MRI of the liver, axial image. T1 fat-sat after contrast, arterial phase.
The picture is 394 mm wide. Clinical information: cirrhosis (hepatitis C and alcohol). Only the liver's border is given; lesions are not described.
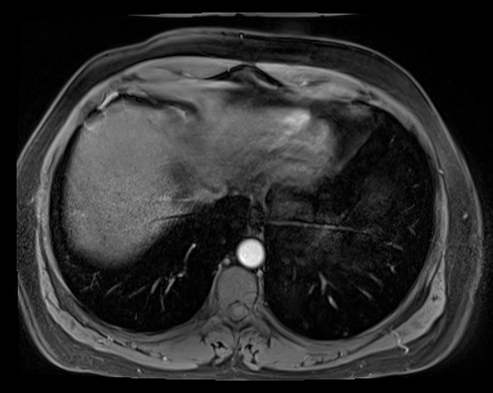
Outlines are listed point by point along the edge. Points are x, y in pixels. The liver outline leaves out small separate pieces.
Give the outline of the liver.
The liver's border passes through (117, 104) (175, 105) (195, 108) (210, 154) (201, 179) (167, 229) (155, 240) (136, 249) (130, 256) (123, 259) (110, 260) (93, 256) (78, 241) (74, 226) (74, 195) (72, 192) (72, 169) (70, 166) (70, 158) (72, 151) (80, 139) (89, 130) (90, 124) (95, 122) (109, 107).